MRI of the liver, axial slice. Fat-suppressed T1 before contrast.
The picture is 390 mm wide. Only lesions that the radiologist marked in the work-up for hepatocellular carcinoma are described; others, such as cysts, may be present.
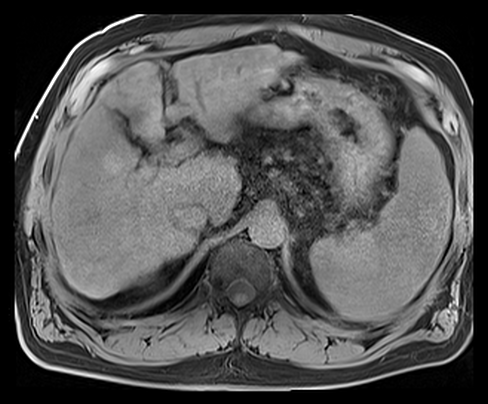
This image shows an 18 mm nodule in segment V. It has high signal on pre-contrast T1.
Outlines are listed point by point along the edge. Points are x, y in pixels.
The outline of the nodule runs through (111, 154) (117, 155) (122, 160) (121, 168) (115, 173) (110, 172) (102, 161) (104, 157). Reading of the full exam: LI-RADS LR-3. Biopsy: well differentiated hepatocellular carcinoma.